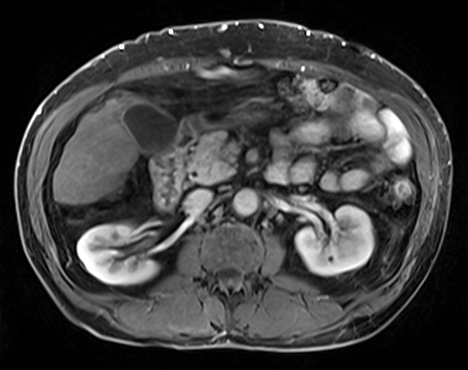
Hepatic MRI, transverse image.
T1 fat-sat after contrast, arterial phase.
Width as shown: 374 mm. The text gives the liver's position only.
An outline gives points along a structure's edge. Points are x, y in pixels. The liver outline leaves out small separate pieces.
Liver outline: (126, 94) (130, 94) (134, 96) (134, 98) (122, 104) (119, 113) (119, 122) (129, 140) (136, 146) (137, 157) (113, 189) (103, 198) (87, 201) (63, 200) (57, 198) (54, 192) (55, 176) (63, 164) (67, 148) (79, 129) (83, 119) (87, 115) (98, 112) (109, 102) (119, 99).